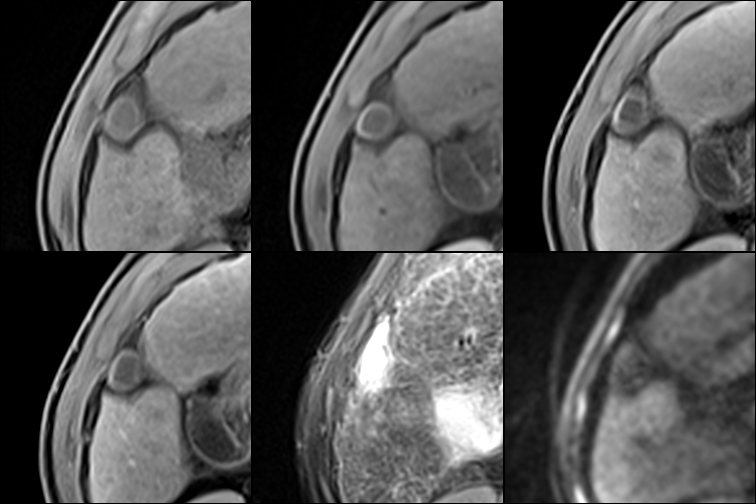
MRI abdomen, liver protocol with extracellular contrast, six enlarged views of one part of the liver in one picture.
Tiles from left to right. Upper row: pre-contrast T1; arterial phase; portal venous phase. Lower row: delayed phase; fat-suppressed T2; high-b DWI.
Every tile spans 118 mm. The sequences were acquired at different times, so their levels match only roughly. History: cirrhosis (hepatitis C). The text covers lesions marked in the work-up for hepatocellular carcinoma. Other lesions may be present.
FINDINGS: There is a 2.9 cm observation in segment V. It has nearly the same signal as the liver on pre-contrast T1. It is brighter than the liver in the arterial phase. It is partly darker than the liver in the portal venous phase (subtle washout) and is bordered by an enhancing capsule. It has nearly the same signal as the liver in the delayed phase. It is mildly hyperintense on T2. It has high signal on high b-value diffusion.
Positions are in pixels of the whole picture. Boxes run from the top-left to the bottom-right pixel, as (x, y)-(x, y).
On the fat-suppressed T2 tile, the observation lies within (384, 392)-(427, 433).
Conclusion: 2.9 cm segment V observation. LR-5 (definitely HCC). Biopsy: well differentiated hepatocellular carcinoma.